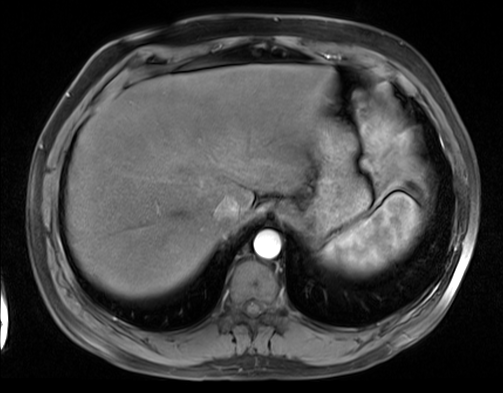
Liver MRI, axial slice.
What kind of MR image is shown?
Arterial phase T1 with fat suppression.
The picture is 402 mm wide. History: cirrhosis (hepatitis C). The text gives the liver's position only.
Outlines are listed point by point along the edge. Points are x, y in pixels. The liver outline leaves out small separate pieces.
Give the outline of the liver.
Liver outline: (270, 66) (275, 68) (311, 68) (315, 70) (328, 71) (329, 81) (324, 100) (303, 146) (302, 167) (298, 180) (289, 186) (255, 186) (234, 174) (227, 174) (226, 180) (229, 184) (252, 196) (247, 207) (243, 210) (241, 199) (235, 195) (218, 195) (212, 203) (209, 216) (213, 224) (223, 228) (228, 228) (227, 235) (209, 249) (200, 266) (191, 275) (170, 288) (153, 293) (127, 292) (125, 290) (115, 289) (90, 274) (80, 261) (73, 241) (69, 220) (69, 200) (71, 171) (76, 160) (77, 152) (99, 118) (114, 102) (128, 92) (165, 79) (193, 77) (207, 73) (244, 68) (268, 68).